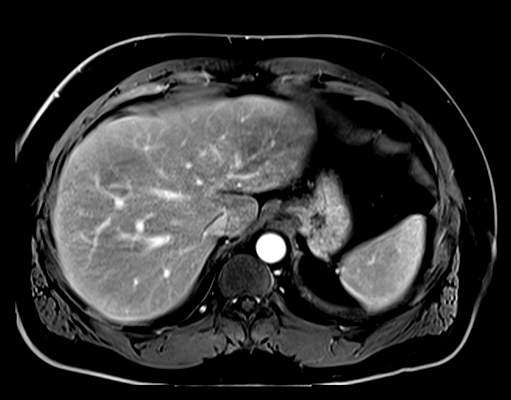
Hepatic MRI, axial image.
Fat-suppressed T1, delayed phase.
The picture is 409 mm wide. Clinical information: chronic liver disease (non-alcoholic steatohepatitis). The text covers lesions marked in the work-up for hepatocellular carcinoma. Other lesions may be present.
Impression: No hepatocellular carcinoma was diagnosed in this patient.